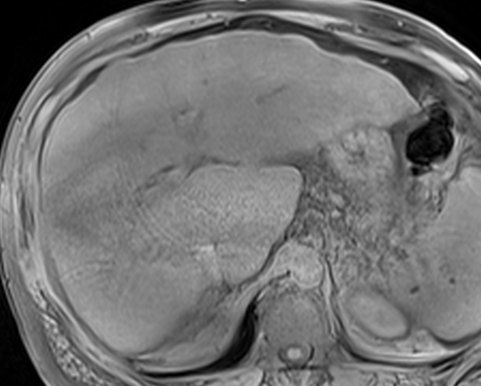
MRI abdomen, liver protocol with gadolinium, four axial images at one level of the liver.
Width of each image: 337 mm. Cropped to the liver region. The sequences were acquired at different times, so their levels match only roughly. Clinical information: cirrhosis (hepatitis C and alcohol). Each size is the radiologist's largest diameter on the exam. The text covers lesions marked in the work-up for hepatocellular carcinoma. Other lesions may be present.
(1/4) Unenhanced T1 fat-sat.
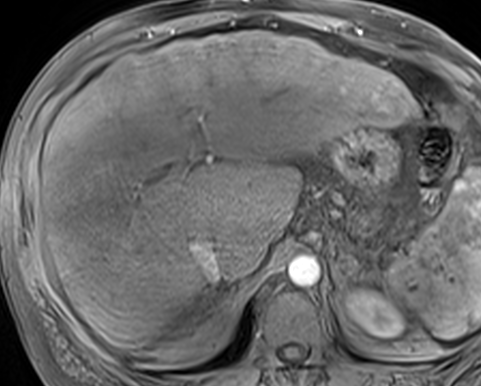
(2/4) Fat-suppressed T1, arterial phase.
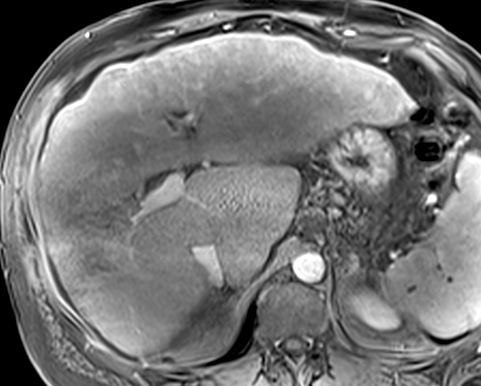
(3/4) T1 fat-sat after contrast, portal venous phase.
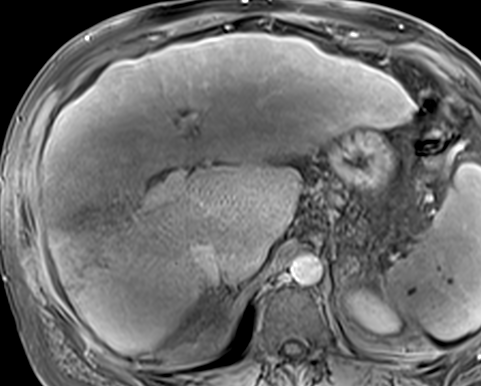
(4/4) T1 fat-sat after contrast, delayed phase.
{"impression": "No hepatocellular carcinoma was diagnosed in this patient."}